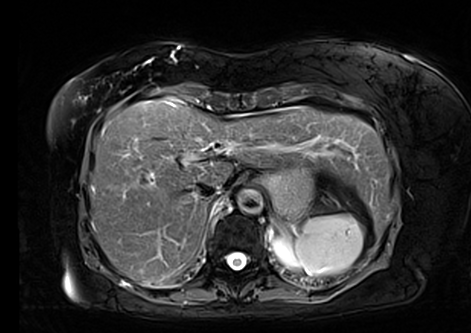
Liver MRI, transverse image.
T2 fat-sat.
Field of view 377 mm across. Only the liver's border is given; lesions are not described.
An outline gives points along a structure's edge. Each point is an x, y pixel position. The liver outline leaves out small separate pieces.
Liver outline: (140, 104) (167, 104) (184, 107) (216, 124) (240, 124) (279, 116) (308, 115) (311, 113) (358, 119) (369, 127) (378, 139) (385, 162) (387, 208) (378, 232) (368, 200) (362, 196) (356, 183) (341, 173) (325, 165) (311, 167) (309, 165) (251, 164) (238, 155) (219, 152) (202, 158) (189, 159) (186, 162) (189, 165) (220, 163) (230, 167) (230, 171) (222, 179) (218, 191) (212, 184) (201, 181) (195, 183) (202, 196) (210, 197) (204, 206) (203, 229) (189, 261) (180, 271) (163, 277) (149, 278) (128, 275) (111, 260) (103, 249) (95, 223) (92, 196) (97, 179) (100, 148) (108, 125) (122, 113).